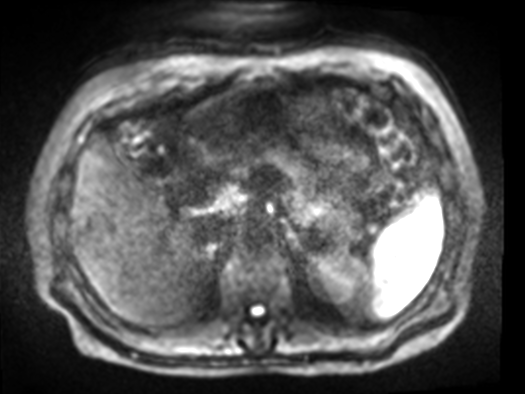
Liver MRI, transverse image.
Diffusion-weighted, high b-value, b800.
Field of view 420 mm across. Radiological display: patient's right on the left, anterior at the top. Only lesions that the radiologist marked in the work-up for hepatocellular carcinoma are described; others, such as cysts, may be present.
- Impression: No HCC was found on this exam. No cirrhosis was recorded.